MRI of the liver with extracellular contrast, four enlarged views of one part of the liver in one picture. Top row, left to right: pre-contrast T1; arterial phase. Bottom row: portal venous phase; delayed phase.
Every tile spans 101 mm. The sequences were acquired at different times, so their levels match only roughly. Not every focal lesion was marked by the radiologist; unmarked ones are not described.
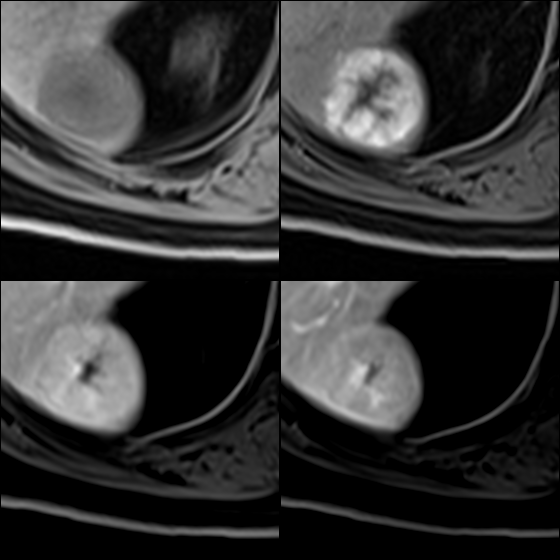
- Findings: This image shows a 50 mm lesion in segments VI and VII. It has low signal on pre-contrast T1. It shows arterial phase hyperenhancement. It stays brighter than the liver in the portal venous phase (no washout). It shows no washout in the delayed phase. An enhancing capsule was recorded for this lesion.
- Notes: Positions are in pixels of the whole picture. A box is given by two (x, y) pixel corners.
- Position: Position of the lesion on the arterial phase tile: (324, 51)-(422, 149). Position of the lesion on the pre-contrast T1 tile: (35, 49)-(136, 147).
- Impression: Lesion of 50 mm in segments VI and VII. Major LI-RADS features recorded: arterial phase hyperenhancement and an enhancing capsule. Further features on the exam: necrosis. LI-RADS LR-5. Diagnosed as hepatocellular carcinoma on imaging.